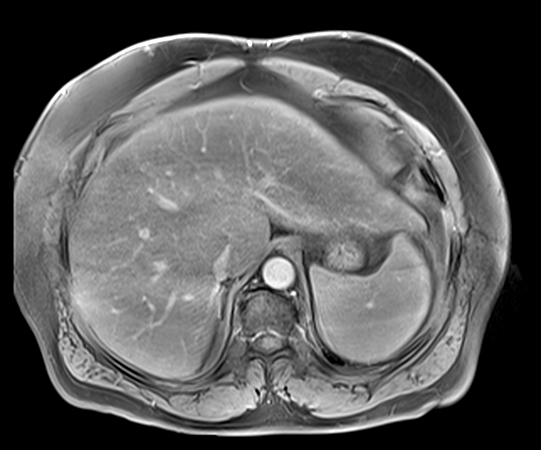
MRI abdomen, liver protocol, axial image.
T1 fat-sat after contrast, portal venous phase.
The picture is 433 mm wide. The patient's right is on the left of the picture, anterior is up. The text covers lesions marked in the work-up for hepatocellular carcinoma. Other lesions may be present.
No hepatocellular carcinoma was diagnosed in this patient. The liver is cirrhotic.